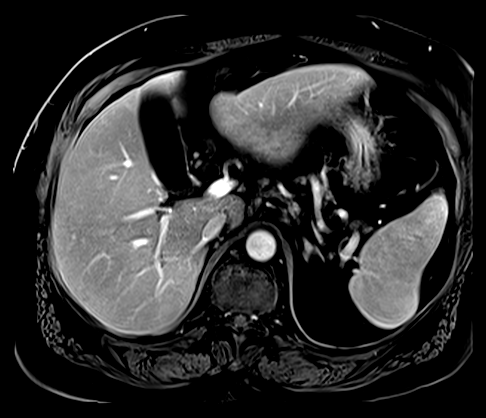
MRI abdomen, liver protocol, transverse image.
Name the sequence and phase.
Portal venous phase T1 with fat suppression.
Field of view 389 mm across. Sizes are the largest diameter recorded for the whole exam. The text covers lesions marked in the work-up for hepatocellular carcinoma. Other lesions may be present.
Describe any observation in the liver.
No HCC was found on this exam. Chronic liver disease without cirrhosis.
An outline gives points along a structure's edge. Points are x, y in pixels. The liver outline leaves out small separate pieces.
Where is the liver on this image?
The liver's border passes through 182,71 184,79 181,85 181,101 184,113 181,116 176,111 175,101 169,92 156,88 141,89 138,92 138,125 144,154 150,172 165,197 157,205 124,214 122,220 136,221 156,212 159,233 153,258 158,259 163,251 170,211 176,203 237,197 243,203 243,211 240,222 232,227 227,223 227,211 214,215 200,229 199,242 190,252 196,254 206,246 205,252 200,259 196,282 177,314 169,321 152,327 128,327 116,324 90,309 69,289 57,263 54,237 57,194 68,160 81,134 93,120 132,90 145,86 155,78. A separate part of the liver in this plane: 310,65 340,65 358,68 366,72 371,77 371,83 367,86 351,91 350,94 342,97 334,104 307,132 300,144 284,161 270,162 262,159 238,143 212,119 210,114 210,103 217,96 227,93 236,97 264,80.